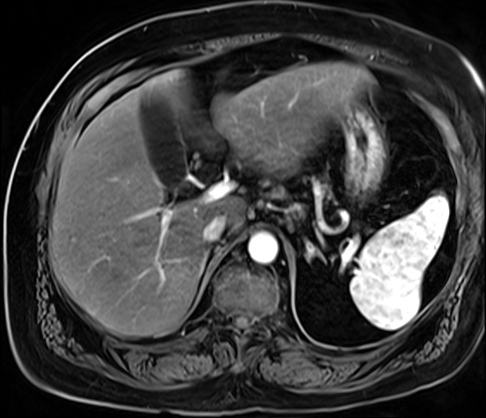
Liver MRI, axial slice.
Arterial phase T1 with fat suppression.
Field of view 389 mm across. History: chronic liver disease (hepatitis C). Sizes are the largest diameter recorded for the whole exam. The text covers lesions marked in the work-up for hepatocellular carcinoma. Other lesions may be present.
Impression: No HCC was found on this exam.
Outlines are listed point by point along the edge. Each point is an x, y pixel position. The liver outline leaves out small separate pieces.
The liver's border passes through 136,91 138,91 139,104 136,112 136,121 142,154 152,176 160,185 163,192 163,197 159,203 159,209 166,214 173,210 217,202 232,197 239,198 244,202 241,215 235,225 228,221 229,214 225,210 215,215 207,222 202,229 202,237 205,242 205,252 195,282 194,293 188,305 173,321 149,331 135,331 116,327 102,320 88,310 68,287 64,274 60,268 55,248 58,213 63,198 66,178 72,160 84,135 109,109. Another part of it: 330,64 347,64 361,68 373,78 373,86 372,88 349,99 325,120 316,136 313,147 308,154 297,163 286,168 266,169 257,164 242,160 232,144 214,126 217,122 216,106 224,98 240,96 249,89 296,68 309,65.